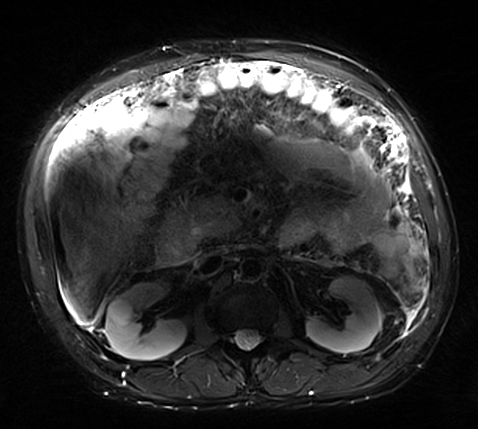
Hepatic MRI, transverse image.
T2 fat-sat.
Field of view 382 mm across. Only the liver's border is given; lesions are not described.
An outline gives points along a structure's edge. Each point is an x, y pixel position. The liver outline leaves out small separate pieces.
Liver outline: (68, 202) (84, 202) (119, 219) (117, 232) (109, 244) (99, 254) (85, 260) (79, 265) (71, 263) (70, 251) (62, 235) (62, 217) (68, 210).